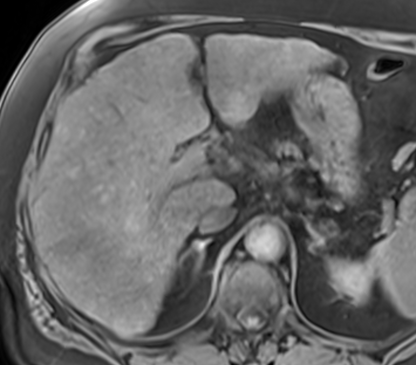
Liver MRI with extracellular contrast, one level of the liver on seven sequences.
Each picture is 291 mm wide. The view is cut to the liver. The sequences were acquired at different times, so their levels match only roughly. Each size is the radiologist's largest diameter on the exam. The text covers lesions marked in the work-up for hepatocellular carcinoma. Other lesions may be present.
Image 1 of 7: Unenhanced T1 fat-sat. A 2.5 cm segment 3 nodule is brighter than the liver on pre-contrast T1.
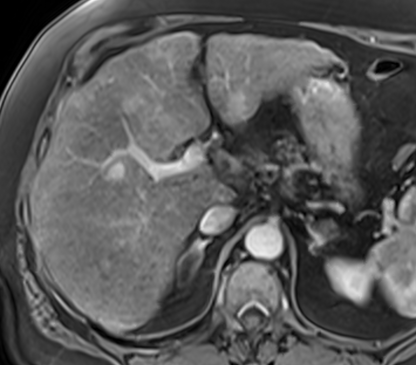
Image 2 of 7: Fat-suppressed T1, arterial phase. The nodule in segment 3 is brighter than the liver in the arterial phase.
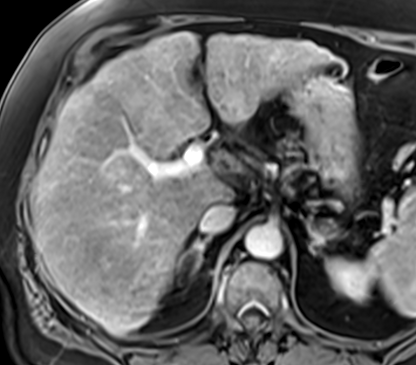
Image 3 of 7: T1 fat-sat after contrast, portal venous phase. The nodule in segment 3 is brighter than the liver in the portal venous phase.
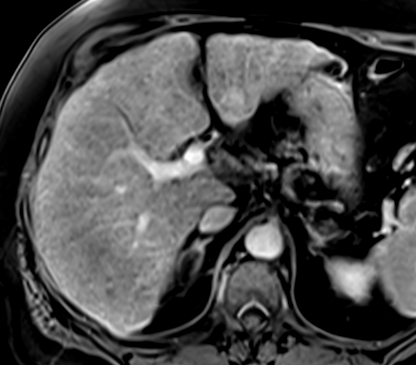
Image 4 of 7: Fat-suppressed T1, delayed phase. The nodule in segment 3 is brighter than the liver in the delayed phase.
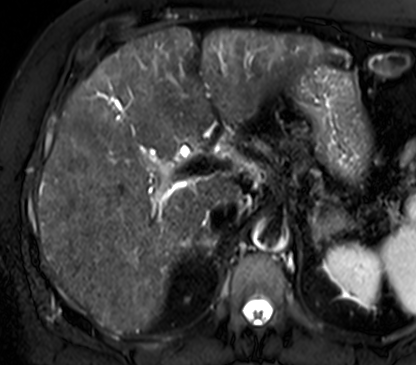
Image 5 of 7: T2 with fat suppression. The nodule in segment 3 is about isointense to the liver on T2.
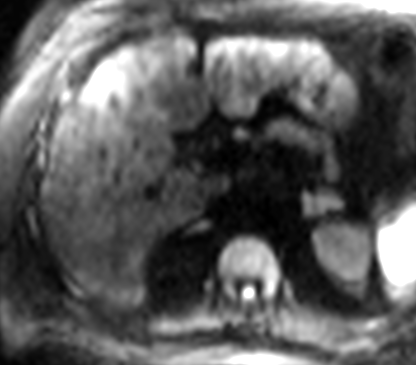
Image 6 of 7: Diffusion-weighted, high b-value (b = 800 s/mm²). The nodule in segment 3 is mildly hyperintense on high b-value diffusion.
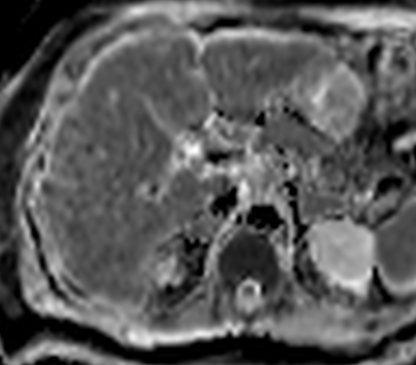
Image 7 of 7: Apparent diffusion coefficient map. The nodule in segment 3 can be seen on the ADC map.
Findings: An enhancing capsule was recorded for this lesion. Washout was recorded for this lesion but is not obvious on these images.
Summary: Nodule of 2.5 cm in segment 3. Major features: arterial phase hyperenhancement, washout and an enhancing capsule. Also recorded: fat in the lesion. LI-RADS LR-5. HCC by imaging criteria. A further 1.4 cm nodule in segment 5 is also in view (LR-5, HCC by imaging). Also in view: a nodule of 1.7 cm in segment 6 (LR-5, HCC by imaging). A further nodule of 1.1 cm in segment 7 is also in view (LR-3, presumed dysplastic nodule).